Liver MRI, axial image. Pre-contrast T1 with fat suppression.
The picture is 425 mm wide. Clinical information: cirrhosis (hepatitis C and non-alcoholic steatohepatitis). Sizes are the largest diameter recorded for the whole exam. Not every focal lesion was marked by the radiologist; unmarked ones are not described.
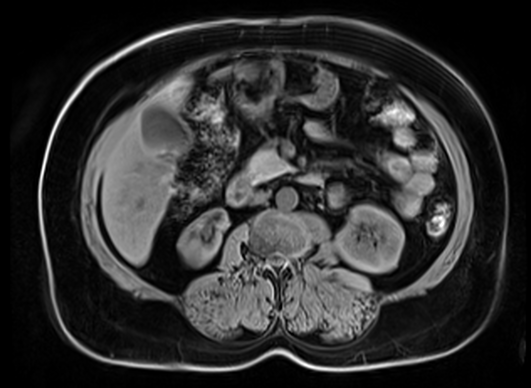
Reading: This image shows a 1.8 cm segment V nodule. It is hypointense on pre-contrast T1. This slice passes off its center.
IMPRESSION: With all sequences, the radiologist's category is LR-5 (definitely HCC). HCC by imaging criteria.